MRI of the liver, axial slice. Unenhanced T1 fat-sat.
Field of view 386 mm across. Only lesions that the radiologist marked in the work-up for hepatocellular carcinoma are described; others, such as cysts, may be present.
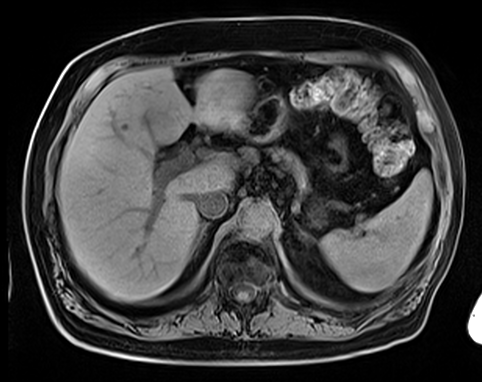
- Findings: This image shows a mass of 6.2 cm in segments II and III. It is hypointense on pre-contrast T1. This slice passes off its center.
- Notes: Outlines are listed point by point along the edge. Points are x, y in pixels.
- Position: Outline of the mass: (223, 77) (241, 78) (252, 82) (252, 85) (257, 88) (252, 104) (230, 106) (221, 110) (207, 109) (203, 106) (199, 102) (199, 91) (202, 86).